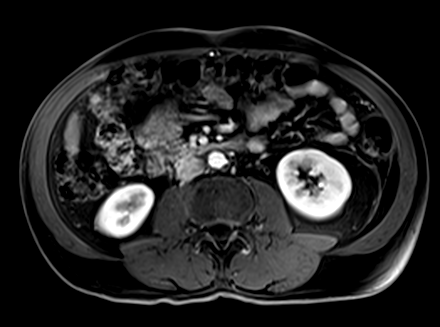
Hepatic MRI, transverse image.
Fat-suppressed T1, portal venous phase.
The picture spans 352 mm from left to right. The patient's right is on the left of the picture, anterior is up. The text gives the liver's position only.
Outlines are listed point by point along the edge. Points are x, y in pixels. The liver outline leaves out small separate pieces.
The outline of the liver runs through (77, 111) (81, 112) (80, 135) (78, 138) (78, 146) (75, 151) (72, 151) (67, 139) (67, 131) (69, 129) (71, 114).